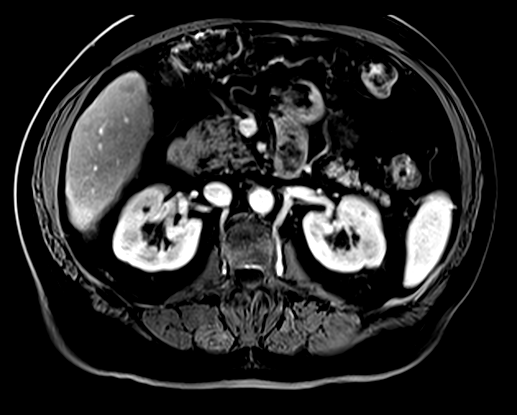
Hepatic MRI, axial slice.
Portal venous phase T1 with fat suppression.
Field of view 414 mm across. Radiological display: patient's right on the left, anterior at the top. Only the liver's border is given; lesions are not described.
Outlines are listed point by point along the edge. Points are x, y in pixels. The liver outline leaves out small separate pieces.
Liver outline: 132,72 139,73 147,92 147,104 150,107 150,112 152,114 150,133 145,141 145,145 142,149 142,158 135,173 114,200 111,207 98,220 94,230 88,234 72,220 69,214 69,199 67,197 67,162 71,154 72,135 87,110 95,104 103,93 117,80 122,79.